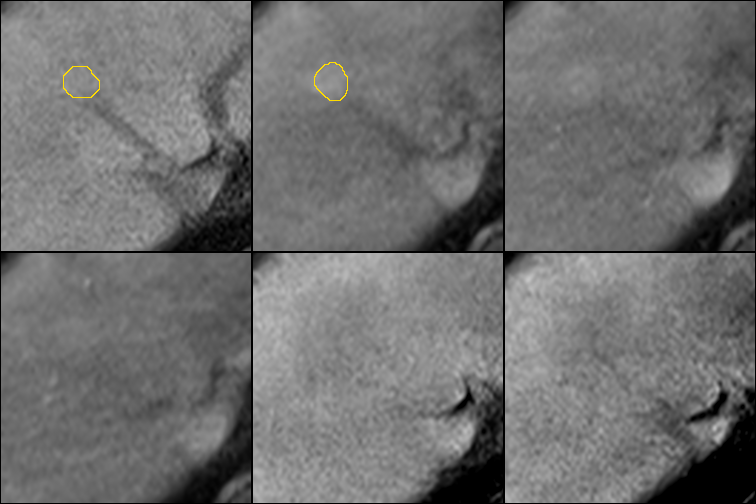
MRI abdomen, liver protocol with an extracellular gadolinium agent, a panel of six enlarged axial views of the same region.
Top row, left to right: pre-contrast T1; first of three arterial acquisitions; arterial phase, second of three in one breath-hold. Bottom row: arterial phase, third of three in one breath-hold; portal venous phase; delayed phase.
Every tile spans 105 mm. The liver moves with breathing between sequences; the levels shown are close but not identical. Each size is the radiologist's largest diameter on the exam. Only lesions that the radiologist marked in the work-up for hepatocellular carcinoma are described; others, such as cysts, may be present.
This image shows a 15 mm lesion in segment 8. It is slightly brighter than the liver on pre-contrast T1. It shows arterial phase hyperenhancement. It has no correlate in the portal venous phase or in the delayed phase.
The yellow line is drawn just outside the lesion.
Major features: arterial phase hyperenhancement. LR-3, intermediate probability of malignancy. The radiologist's working diagnosis was a dysplastic nodule.